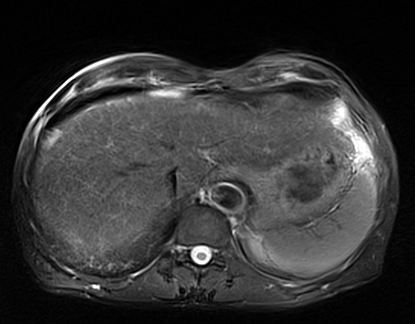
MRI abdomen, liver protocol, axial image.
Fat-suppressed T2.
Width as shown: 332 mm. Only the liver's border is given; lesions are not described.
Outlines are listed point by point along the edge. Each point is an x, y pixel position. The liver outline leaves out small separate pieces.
The liver's border passes through 169,98 184,98 220,109 242,112 263,120 289,121 300,118 318,118 329,123 345,141 339,143 324,137 291,149 256,166 236,166 224,163 210,169 184,195 179,193 181,168 175,166 167,169 163,173 163,180 172,198 171,205 161,222 157,237 145,251 129,259 105,265 86,265 66,257 47,238 39,221 34,201 36,178 50,147 67,129 97,112 131,103.